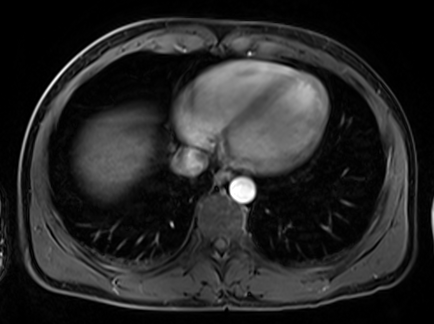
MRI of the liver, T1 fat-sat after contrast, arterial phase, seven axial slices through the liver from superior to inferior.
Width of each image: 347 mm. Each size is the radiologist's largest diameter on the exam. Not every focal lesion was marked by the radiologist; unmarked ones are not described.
1.
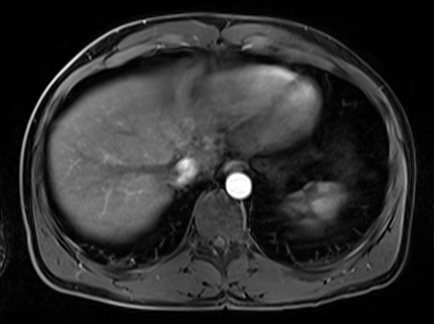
2.
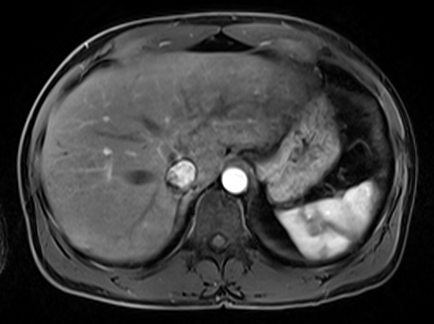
3.
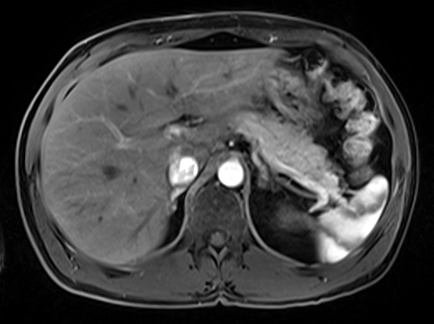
4.
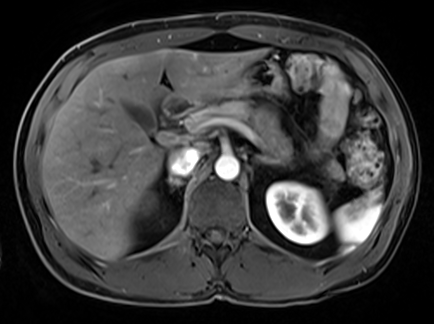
5.
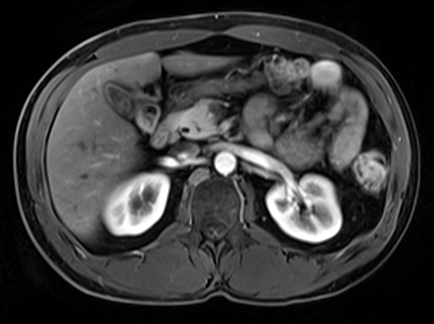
6.
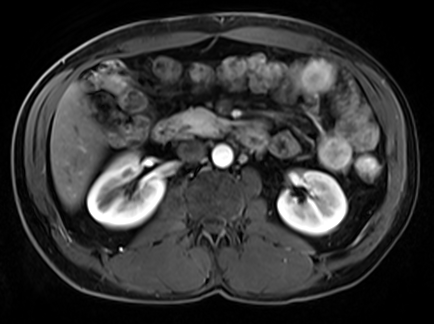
7.
IMPRESSION: This patient had no HCC. No cirrhosis was recorded.